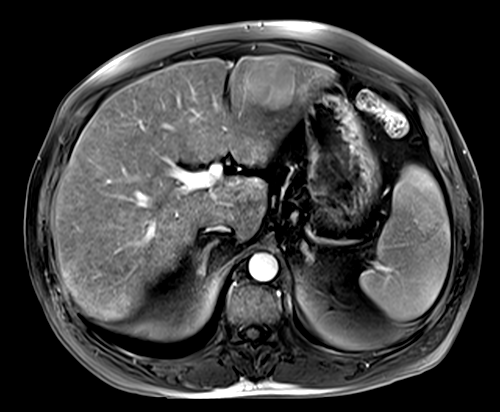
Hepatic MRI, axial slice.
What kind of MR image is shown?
Portal venous phase T1 with fat suppression.
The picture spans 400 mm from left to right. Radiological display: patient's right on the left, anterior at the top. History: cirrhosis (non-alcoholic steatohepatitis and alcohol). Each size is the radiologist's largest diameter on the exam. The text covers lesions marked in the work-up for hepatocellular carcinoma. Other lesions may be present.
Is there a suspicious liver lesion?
This image shows a 42 mm observation in segment III. It is brighter than the liver in the portal venous phase. An enhancing capsule in the portal venous phase was recorded for this lesion. Washout in the portal venous phase was recorded for this lesion but is not obvious on this image.
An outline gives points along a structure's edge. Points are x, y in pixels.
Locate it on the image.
Outline of the observation: 265,66 285,66 292,70 292,81 294,85 290,95 290,101 285,106 270,107 262,103 254,95 249,79 256,71.
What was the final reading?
On the whole exam it was read as LR-5, definitely HCC. HCC by imaging criteria.